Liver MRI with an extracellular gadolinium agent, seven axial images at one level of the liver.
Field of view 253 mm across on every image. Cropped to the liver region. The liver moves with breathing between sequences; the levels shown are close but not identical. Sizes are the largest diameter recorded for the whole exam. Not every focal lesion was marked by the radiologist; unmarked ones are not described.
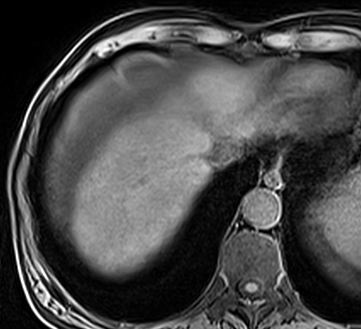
Image 1: Fat-suppressed T1 before contrast.
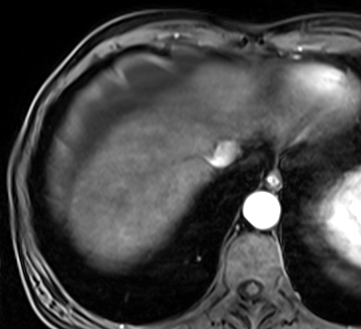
Image 2: T1 fat-sat after contrast, arterial phase.
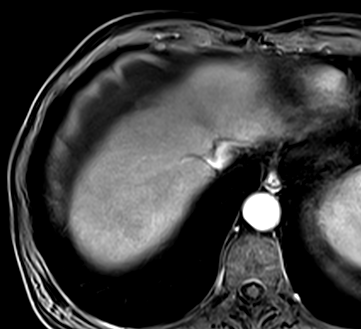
Image 3: T1 fat-sat after contrast, portal venous phase.
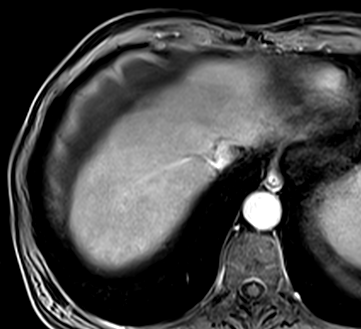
Image 4: Delayed phase T1 with fat suppression.
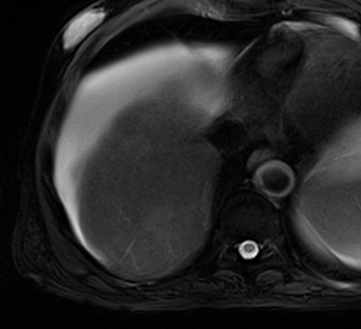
Image 5: T2 fat-sat.
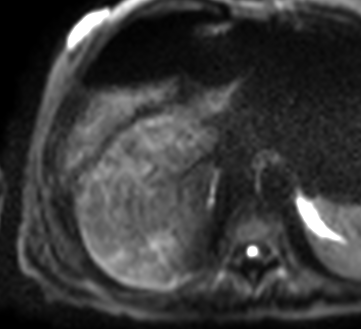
Image 6: Diffusion-weighted, high b-value (b = 800).
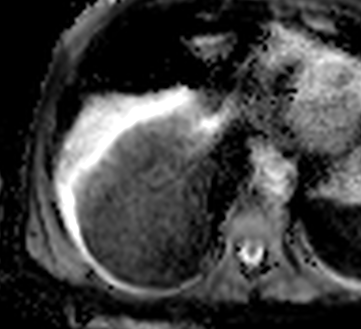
Image 7: Apparent diffusion coefficient map.
IMPRESSION: This patient had no HCC. Background: cirrhosis.